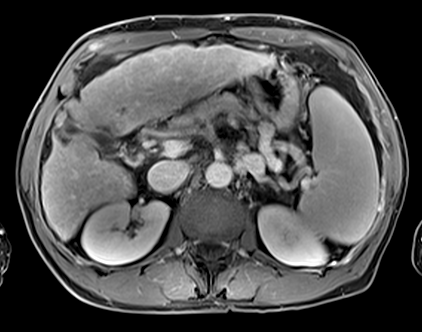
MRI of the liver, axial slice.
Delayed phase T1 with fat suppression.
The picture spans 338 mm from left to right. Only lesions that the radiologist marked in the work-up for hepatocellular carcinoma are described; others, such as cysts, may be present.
A 2.9 cm segment V observation is seen. It shows subtle washout in the delayed phase. This slice passes off its center. An enhancing capsule in the delayed phase was recorded for this lesion.
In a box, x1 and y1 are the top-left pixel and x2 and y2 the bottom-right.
Position of the observation: x1=71 y1=139 x2=93 y2=161. On the whole exam it was read as LR-5 (definitely HCC). Tissue diagnosis: well differentiated HCC.